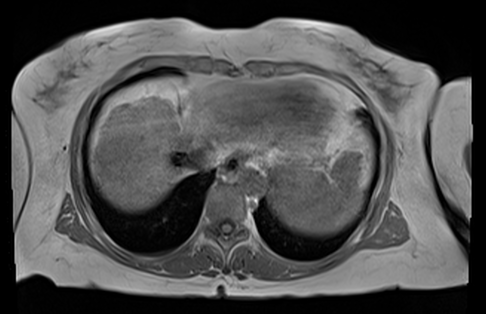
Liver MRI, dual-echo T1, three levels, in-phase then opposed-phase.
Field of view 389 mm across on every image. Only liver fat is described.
(1/6) T1 in-phase.
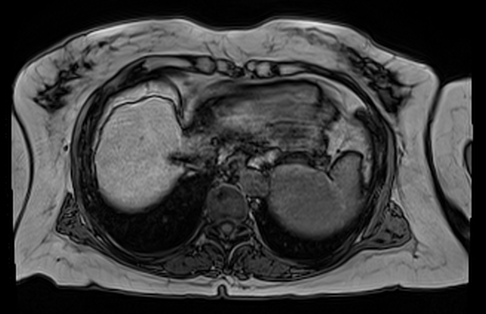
(2/6) T1 out-of-phase.
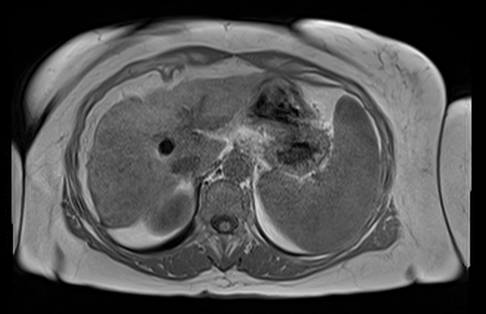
(3/6) In-phase T1.
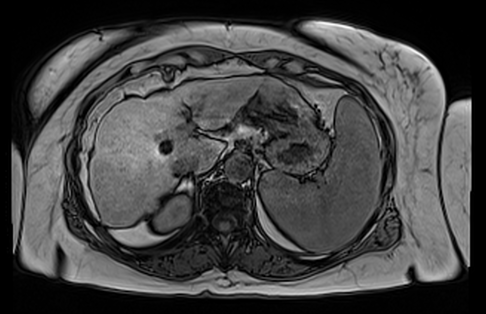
(4/6) Opposed-phase T1.
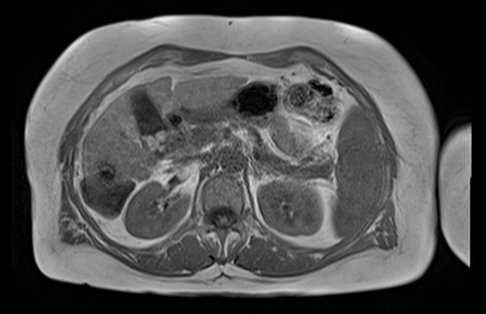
(5/6) In-phase T1.
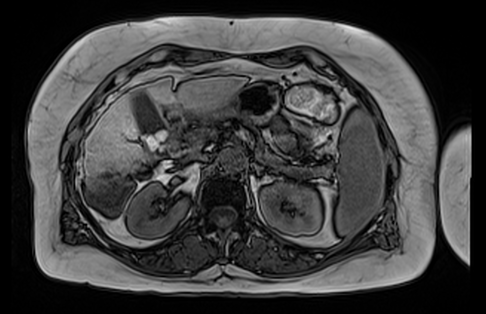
(6/6) T1 out-of-phase.
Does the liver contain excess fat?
No hepatic steatosis was recorded. The liver keeps its signal on the opposed-phase images.